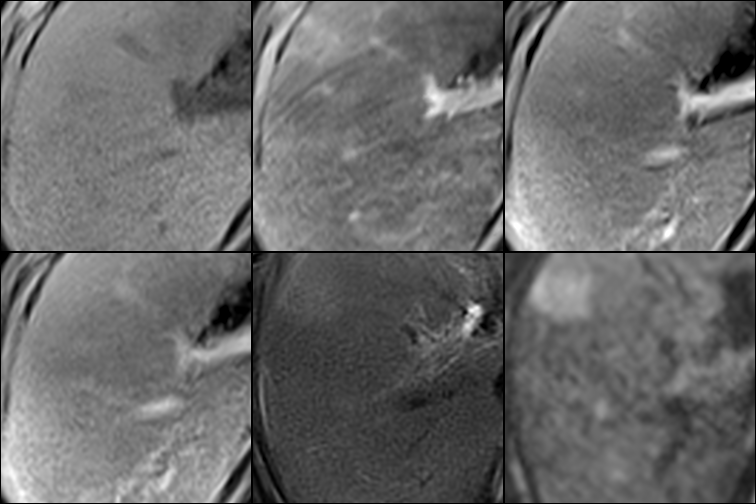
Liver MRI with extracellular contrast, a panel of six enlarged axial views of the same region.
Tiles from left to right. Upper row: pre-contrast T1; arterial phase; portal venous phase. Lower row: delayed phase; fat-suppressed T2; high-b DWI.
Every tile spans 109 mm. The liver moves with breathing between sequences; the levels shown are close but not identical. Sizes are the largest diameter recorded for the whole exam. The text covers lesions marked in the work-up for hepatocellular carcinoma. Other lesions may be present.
{"findings": "A 9 mm nodule in segment 8 is seen. It shows arterial phase hyperenhancement. It is about isointense to the liver in the portal venous phase and has no enhancing capsule. It is hyperintense on high b-value diffusion. It cannot be told from the liver on pre-contrast T1, in the delayed phase or on T2. The radiologist also recorded washout in the portal venous phase, which is at most subtle on these views.",
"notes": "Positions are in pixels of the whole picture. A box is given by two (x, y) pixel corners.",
"position": "Position of the 9 mm nodule in segment 8 on the arterial phase tile: (343, 151)-(358, 163).", "impression": "9 mm segment 8 nodule. Major LI-RADS features recorded: arterial phase hyperenhancement and washout. LI-RADS category LR-4 (probably HCC). Recorded as a presumed dysplastic nodule; not diagnosed as HCC. A further 35 mm segment 8 mass is also in view (LR-5, biopsy-proven HCC)."}